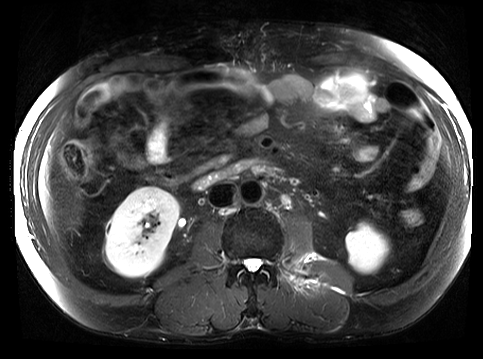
Liver MRI, axial slice.
T2 fat-sat.
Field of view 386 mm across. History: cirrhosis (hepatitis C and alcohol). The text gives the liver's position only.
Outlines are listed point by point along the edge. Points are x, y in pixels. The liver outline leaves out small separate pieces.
The outline of the liver runs through (55, 161) (73, 187) (80, 202) (78, 216) (68, 223) (63, 223) (58, 220) (53, 205) (53, 169).